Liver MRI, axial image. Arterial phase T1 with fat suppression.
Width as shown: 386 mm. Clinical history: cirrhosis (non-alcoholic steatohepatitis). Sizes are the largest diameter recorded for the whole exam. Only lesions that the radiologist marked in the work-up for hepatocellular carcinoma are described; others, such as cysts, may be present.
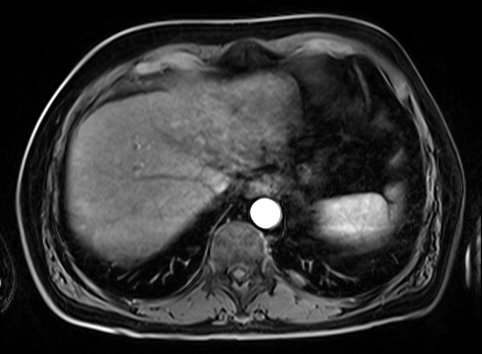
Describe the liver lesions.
This image shows a 12 mm segment 4 nodule. It shows arterial phase hyperenhancement. It is cut away from its widest part here.